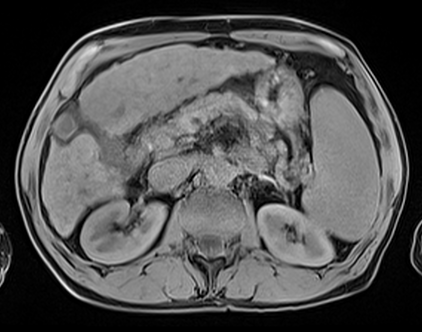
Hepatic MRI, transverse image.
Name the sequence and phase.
Fat-suppressed T1 before contrast.
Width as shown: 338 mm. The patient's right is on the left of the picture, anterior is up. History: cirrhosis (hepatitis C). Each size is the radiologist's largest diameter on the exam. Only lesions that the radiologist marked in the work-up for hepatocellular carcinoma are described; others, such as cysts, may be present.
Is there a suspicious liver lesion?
There is a 29 mm lesion in segment V. It is about isointense to the liver on pre-contrast T1.